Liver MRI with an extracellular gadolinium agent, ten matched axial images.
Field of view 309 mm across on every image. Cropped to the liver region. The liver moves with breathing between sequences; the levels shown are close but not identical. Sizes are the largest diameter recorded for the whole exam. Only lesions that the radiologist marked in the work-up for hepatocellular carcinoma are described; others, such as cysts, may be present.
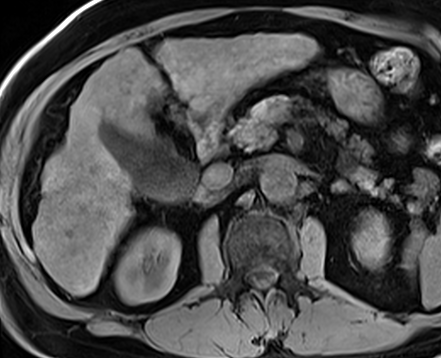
1. Pre-contrast T1 with fat suppression. The 45 mm lesion in segment IV is not visible on pre-contrast T1.
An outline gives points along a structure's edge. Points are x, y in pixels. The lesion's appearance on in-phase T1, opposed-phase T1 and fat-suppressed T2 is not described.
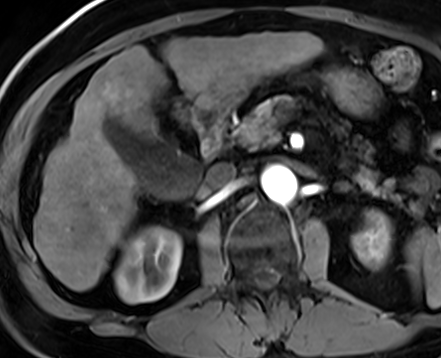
2. Arterial phase, first of three in one breath-hold.
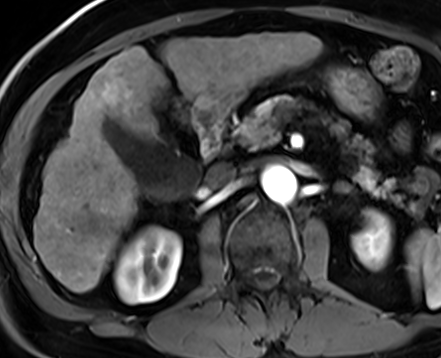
3. Arterial phase, second of three in one breath-hold.
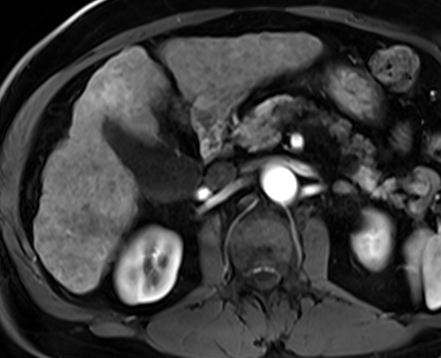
4. Arterial phase, third of three in one breath-hold. The lesion is hyperenhancing in the arterial phase. The outline of the lesion runs through 104,78 108,78 112,81 122,81 130,92 130,102 128,108 123,113 114,114 105,111 94,103 90,95 90,88 93,84.
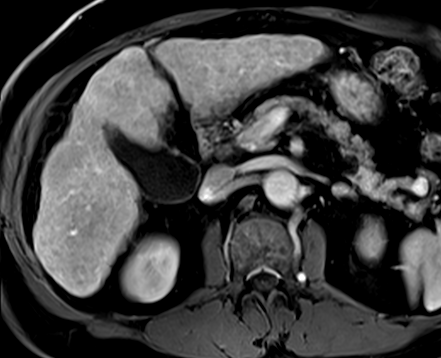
5. Portal venous phase T1 with fat suppression. The lesion has nearly the same signal as the liver in the portal venous phase. The outline of the lesion runs through 123,77 128,77 140,99 140,110 137,115 133,117 125,117 123,115 103,112 94,100 94,87 96,84 113,84.
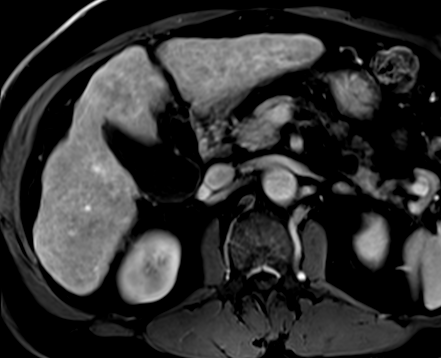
6. Fat-suppressed T1, delayed phase. The lesion is darker than the liver in the delayed phase (washout). Outline of the lesion: 99,77 116,77 118,79 128,80 132,91 139,101 139,111 135,115 118,115 102,108 92,92 94,82.
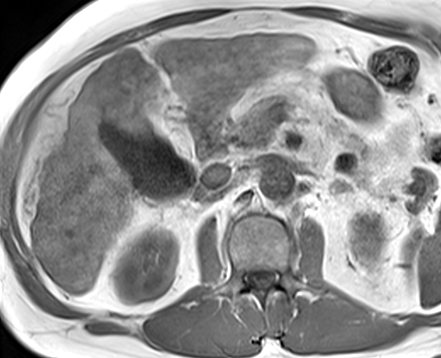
7. In-phase T1.
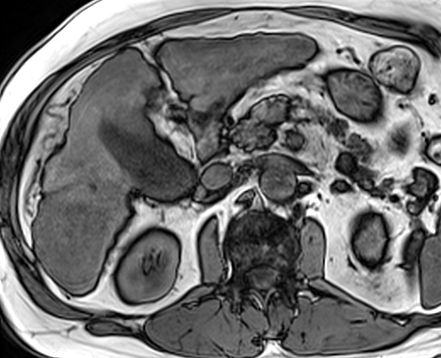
8. T1 out-of-phase.
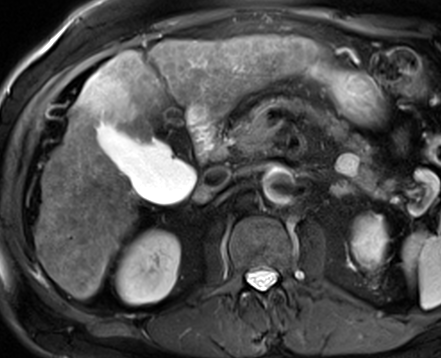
9. T2 fat-sat.
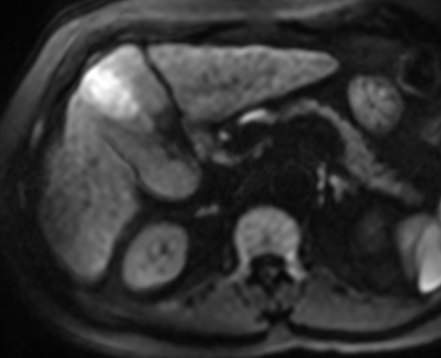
10. DWI at high b-value (b = 800). The lesion is hyperintense on high b-value diffusion. The outline of the lesion runs through 98,69 112,71 122,81 124,88 136,105 136,112 133,117 118,119 105,115 93,101 85,79 91,71.
Major features: arterial phase hyperenhancement and washout. LR-5, definitely HCC. Diagnosed as hepatocellular carcinoma on imaging.